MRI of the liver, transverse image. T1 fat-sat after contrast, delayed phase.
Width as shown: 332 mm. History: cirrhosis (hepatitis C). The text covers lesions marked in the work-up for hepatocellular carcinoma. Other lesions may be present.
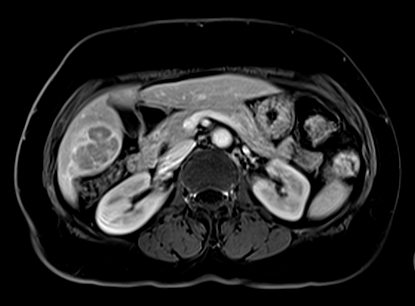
{"findings": "A 4.7 cm segment 5 lesion is seen. It shows washout in the delayed phase and is bordered by an enhancing capsule.",
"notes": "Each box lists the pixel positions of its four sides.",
"position": "Position of the lesion: left=72, top=124, right=119, bottom=172.", "impression": "On the whole exam it was read as LI-RADS LR-5. Tissue diagnosis: well differentiated HCC."}